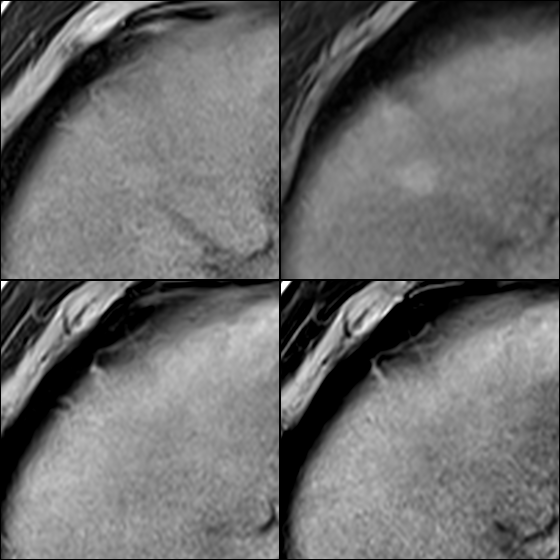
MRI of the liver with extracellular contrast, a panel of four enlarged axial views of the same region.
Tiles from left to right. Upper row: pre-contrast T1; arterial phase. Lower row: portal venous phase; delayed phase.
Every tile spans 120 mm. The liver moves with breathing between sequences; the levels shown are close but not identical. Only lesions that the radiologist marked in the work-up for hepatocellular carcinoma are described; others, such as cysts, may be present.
Reading: There is a 1.5 cm nodule in segment 8. It is slightly brighter than the liver on pre-contrast T1. It is hyperenhancing in the arterial phase. It has no correlate in the portal venous phase or in the delayed phase.
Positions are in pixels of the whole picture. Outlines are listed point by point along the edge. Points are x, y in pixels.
On the arterial phase tile, the outline of the nodule runs through 418,162 425,163 433,171 433,190 423,195 413,191 407,183 408,169 412,163. Outline of the nodule on the pre-contrast T1 tile: 140,163 151,166 157,178 157,186 151,192 136,192 125,178 128,169.
Summary: 1.5 cm nodule in segment 8. Major LI-RADS features recorded: arterial phase hyperenhancement. LR-3, intermediate probability of malignancy. Recorded as a presumed dysplastic nodule; not diagnosed as HCC.